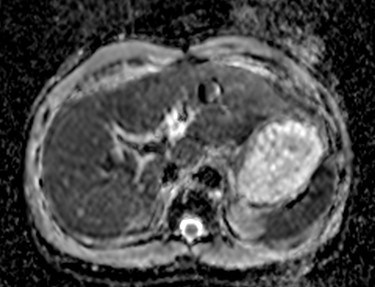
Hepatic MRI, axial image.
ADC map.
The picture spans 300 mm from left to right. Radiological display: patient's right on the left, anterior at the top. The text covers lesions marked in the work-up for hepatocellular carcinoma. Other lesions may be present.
Findings: This image shows a 14 mm lesion in segment 5. It is visible on the ADC map. An 18 mm segment 2 lesion is seen. It can be seen on the ADC map.
Summary: Whole exam. The lesion in segment 5: LR-5, HCC by imaging. The lesion in segment 2: LR-5, HCC by imaging.